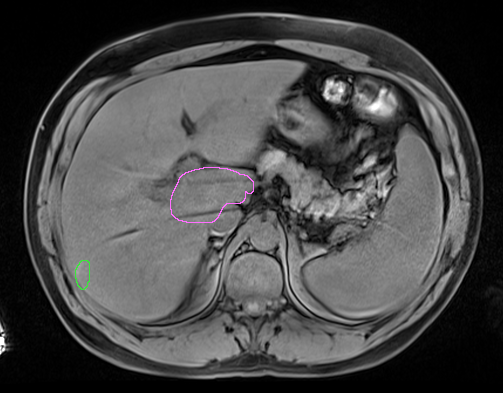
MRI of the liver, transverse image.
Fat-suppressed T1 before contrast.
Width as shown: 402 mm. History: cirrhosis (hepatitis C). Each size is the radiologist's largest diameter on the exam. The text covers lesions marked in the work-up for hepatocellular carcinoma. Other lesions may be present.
- Findings: A lesion of 1.9 cm in segment 7 is seen. It is about isointense to the liver on pre-contrast T1. Lesion of 7.0 cm in segment 1. It has nearly the same signal as the liver on pre-contrast T1.
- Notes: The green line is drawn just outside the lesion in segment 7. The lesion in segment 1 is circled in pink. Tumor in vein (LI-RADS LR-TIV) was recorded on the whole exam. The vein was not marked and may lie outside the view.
- Impression: Whole exam. The lesion in segment 7: LR-5, biopsy-proven HCC. The lesion in segment 1: recorded as HCC.